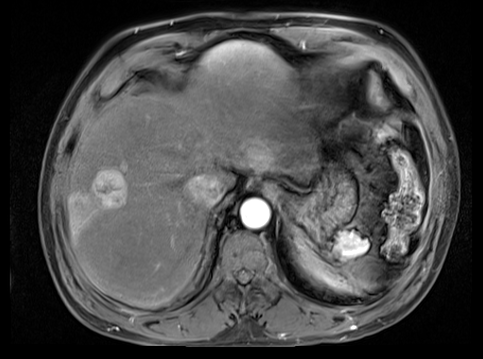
Liver MRI, transverse image.
T1 fat-sat after contrast, arterial phase.
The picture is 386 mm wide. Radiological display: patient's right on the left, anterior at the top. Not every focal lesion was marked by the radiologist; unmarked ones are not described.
Findings: 21 mm segment VIII observation. It shows arterial phase hyperenhancement. It is cut away from its widest part here. This image shows a 37 mm segment VIII observation. It is hyperenhancing in the arterial phase.
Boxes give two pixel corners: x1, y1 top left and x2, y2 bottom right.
Position of the 21 mm observation in segment VIII: x1=72 y1=193 x2=88 y2=209. Bounding box of the 37 mm observation in segment VIII: x1=91 y1=170 x2=126 y2=208.
IMPRESSION: Whole exam. The 21 mm observation in segment VIII: LR-5, HCC by imaging. The 37 mm observation in segment VIII: LR-5, biopsy-proven HCC.